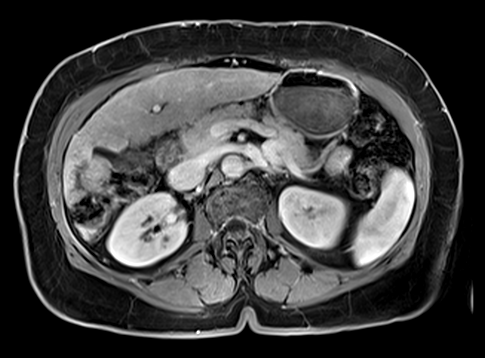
Hepatic MRI, transverse image.
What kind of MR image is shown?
Portal venous phase T1 with fat suppression.
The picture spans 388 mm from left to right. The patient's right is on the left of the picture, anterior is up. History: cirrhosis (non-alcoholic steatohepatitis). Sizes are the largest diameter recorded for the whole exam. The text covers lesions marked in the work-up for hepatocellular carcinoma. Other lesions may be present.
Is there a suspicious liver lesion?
3.0 cm segment V lesion. It is about isointense to the liver in the portal venous phase.
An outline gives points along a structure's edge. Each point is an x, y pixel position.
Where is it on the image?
Outline of the lesion: 95,160 103,160 107,163 109,166 109,179 101,187 88,190 83,187 81,183 81,177 92,166.